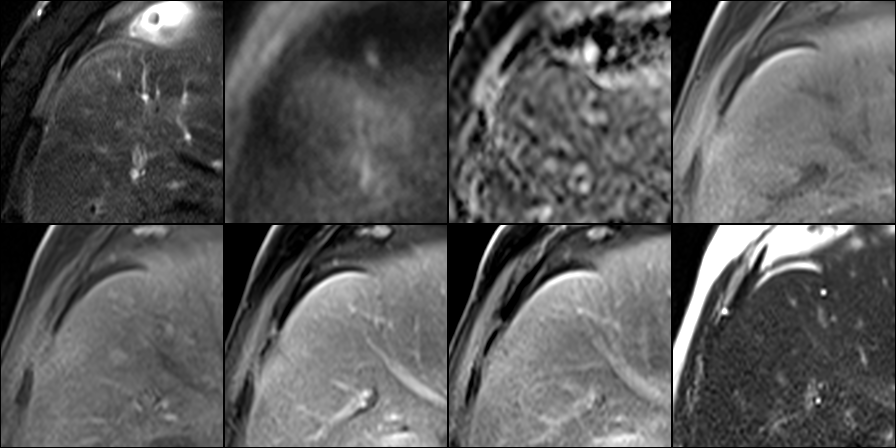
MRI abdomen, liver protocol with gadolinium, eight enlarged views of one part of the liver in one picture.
Tiles from left to right. Upper row: fat-suppressed T2; high-b DWI; ADC map; pre-contrast T1. Lower row: arterial phase; portal venous phase; delayed phase; T2 HASTE.
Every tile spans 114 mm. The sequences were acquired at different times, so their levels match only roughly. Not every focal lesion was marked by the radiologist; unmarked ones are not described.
Summary: No hepatocellular carcinoma was diagnosed in this patient. The liver is cirrhotic.